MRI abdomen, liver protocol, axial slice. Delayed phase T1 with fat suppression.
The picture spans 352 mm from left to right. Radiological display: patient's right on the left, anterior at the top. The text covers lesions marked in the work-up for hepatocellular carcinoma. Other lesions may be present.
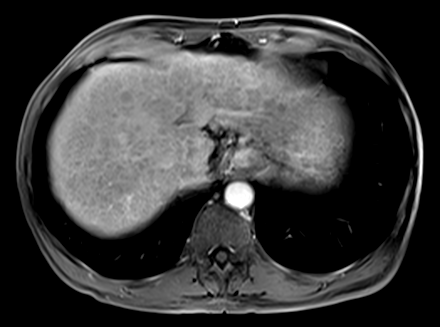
This image shows a 17 mm segment I observation. It is about isointense to the liver in the delayed phase and has an enhancing capsule. This slice passes off its center. Washout in the delayed phase was recorded for this lesion and is subtle at most on this image.
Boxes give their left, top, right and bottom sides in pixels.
The observation lies within left=193, top=168, right=204, bottom=178. With all sequences, the radiologist's category is LR-5, definitely HCC. Diagnosed as hepatocellular carcinoma on imaging.